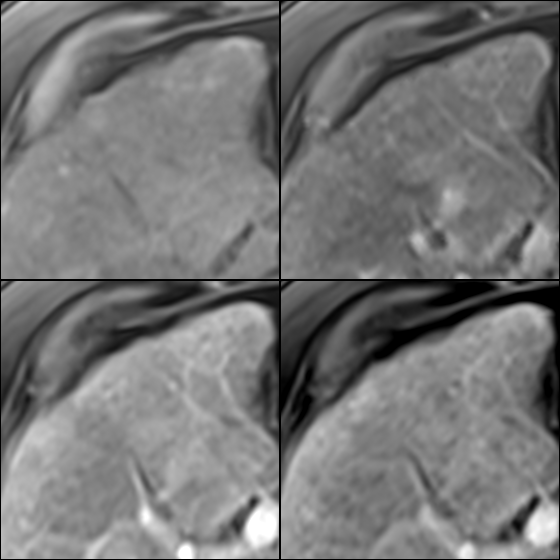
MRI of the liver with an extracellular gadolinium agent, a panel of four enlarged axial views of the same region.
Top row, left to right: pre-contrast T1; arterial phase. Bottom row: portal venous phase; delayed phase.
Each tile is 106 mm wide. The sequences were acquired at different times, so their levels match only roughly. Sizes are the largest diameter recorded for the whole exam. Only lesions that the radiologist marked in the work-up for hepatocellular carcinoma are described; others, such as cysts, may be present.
Description: There is a 15 mm lesion in segment 4. It is hyperenhancing in the arterial phase. It stays brighter than the liver in the portal venous phase (no washout) and has no enhancing capsule. It is about isointense to the liver in the delayed phase. It has no correlate on pre-contrast T1. The radiologist also recorded washout in the delayed phase, which is at most subtle on these views. It is cut away from its widest part on these views.
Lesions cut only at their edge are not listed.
Summary: 15 mm lesion in segment 4. LR-4, probably HCC. The major features alone would give LR-5; the radiologist chose one step lower. The radiologist's working diagnosis was a dysplastic nodule.